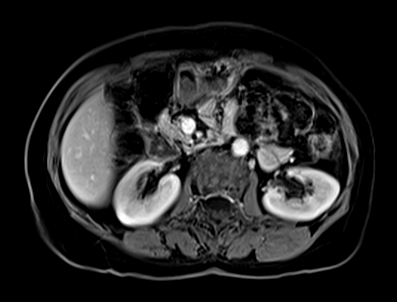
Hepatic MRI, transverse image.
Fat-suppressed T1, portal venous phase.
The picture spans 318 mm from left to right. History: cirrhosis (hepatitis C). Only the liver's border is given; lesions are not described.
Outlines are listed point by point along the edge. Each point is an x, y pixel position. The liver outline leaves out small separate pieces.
Liver outline: (101, 89) (104, 98) (113, 111) (113, 148) (111, 150) (113, 154) (113, 179) (105, 202) (101, 205) (95, 205) (84, 200) (74, 190) (66, 173) (62, 154) (66, 131) (72, 119) (78, 110) (98, 90).